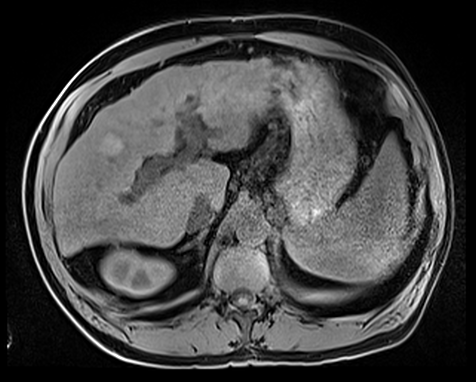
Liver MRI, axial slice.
Unenhanced T1 fat-sat.
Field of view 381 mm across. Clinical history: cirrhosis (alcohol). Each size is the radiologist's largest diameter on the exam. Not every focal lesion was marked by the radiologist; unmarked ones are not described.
- Findings: A 28 mm nodule in segment 8 is seen. It is hyperintense on pre-contrast T1.
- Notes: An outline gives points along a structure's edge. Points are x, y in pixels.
- Position: Outline of the nodule: 108,132 119,136 119,139 123,145 122,151 116,156 104,154 99,148 101,139.